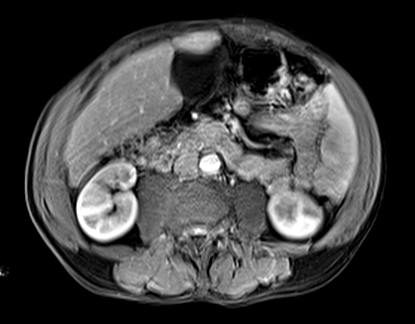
Hepatic MRI, axial image.
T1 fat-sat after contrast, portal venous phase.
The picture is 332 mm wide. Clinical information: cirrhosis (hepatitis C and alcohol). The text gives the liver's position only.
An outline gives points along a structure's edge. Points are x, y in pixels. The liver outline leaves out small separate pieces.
The liver's border passes through (159, 44) (169, 44) (173, 48) (168, 65) (168, 71) (166, 73) (166, 81) (180, 100) (166, 113) (122, 138) (115, 145) (104, 150) (94, 164) (80, 177) (77, 184) (71, 184) (68, 176) (68, 164) (65, 159) (64, 151) (72, 129) (80, 115) (98, 96) (102, 83) (111, 72) (113, 72) (129, 57) (150, 50). A separate part of the liver in this plane: (190, 34) (214, 34) (217, 35) (217, 38) (203, 49) (178, 46) (173, 42) (178, 37).